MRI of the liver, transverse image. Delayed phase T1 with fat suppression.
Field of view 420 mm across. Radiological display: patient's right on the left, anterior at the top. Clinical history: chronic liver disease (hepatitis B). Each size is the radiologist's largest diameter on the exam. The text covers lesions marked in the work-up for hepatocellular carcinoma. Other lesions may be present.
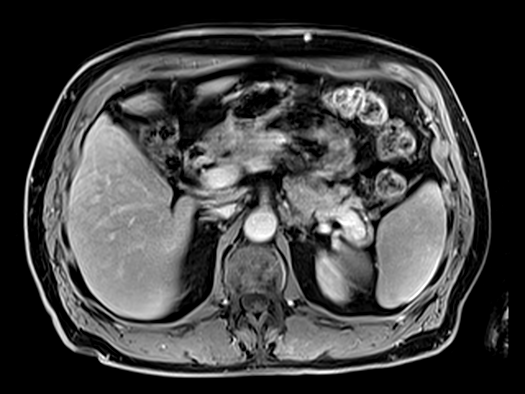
- Impression: This patient had no HCC.